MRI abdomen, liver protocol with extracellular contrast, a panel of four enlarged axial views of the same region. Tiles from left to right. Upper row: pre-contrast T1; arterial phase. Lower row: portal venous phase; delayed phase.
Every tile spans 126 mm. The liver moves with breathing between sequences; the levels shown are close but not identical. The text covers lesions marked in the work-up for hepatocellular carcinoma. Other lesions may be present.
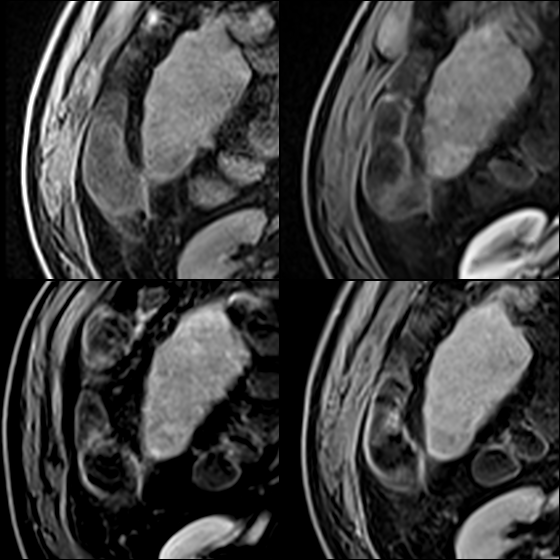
Findings: A 23 mm nodule in segment 6 is seen. It is darker than the liver on pre-contrast T1. It is hyperenhancing in the arterial phase. It is partly darker than the liver in the portal venous phase (subtle washout) and has an enhancing capsule. It is darker than the liver in the delayed phase (washout).
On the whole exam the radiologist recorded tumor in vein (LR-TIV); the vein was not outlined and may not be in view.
Summary: 23 mm nodule in segment 6. Recorded as hepatocellular carcinoma.